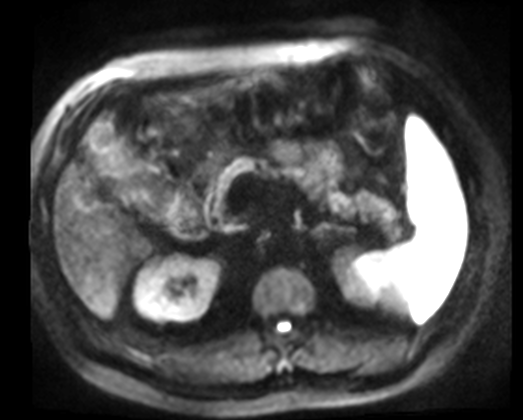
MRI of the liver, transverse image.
Diffusion-weighted, high b-value (b = 800).
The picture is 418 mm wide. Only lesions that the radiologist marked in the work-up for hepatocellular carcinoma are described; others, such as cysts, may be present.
- Findings: Nodule of 18 mm in segment 5. It is brighter than the liver on high b-value diffusion.
- Impression: Reading of the full exam: LR-4, probably HCC. The radiologist's working diagnosis was a dysplastic nodule.